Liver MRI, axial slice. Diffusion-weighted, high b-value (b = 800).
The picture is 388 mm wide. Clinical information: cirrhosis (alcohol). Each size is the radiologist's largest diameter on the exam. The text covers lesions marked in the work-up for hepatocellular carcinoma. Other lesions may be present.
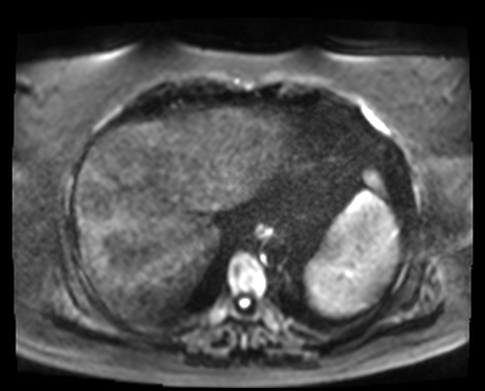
This patient had no HCC.